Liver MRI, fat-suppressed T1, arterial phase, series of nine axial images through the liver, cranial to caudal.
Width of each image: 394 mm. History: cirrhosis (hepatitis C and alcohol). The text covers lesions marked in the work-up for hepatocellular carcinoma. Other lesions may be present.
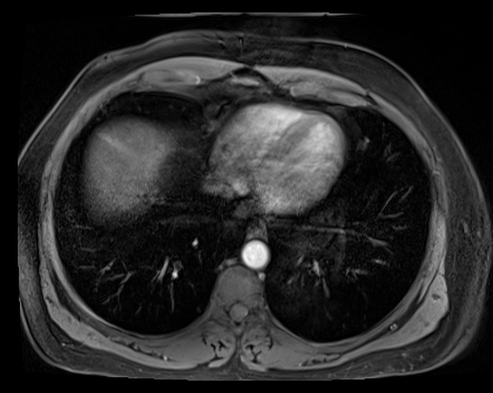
Image 1
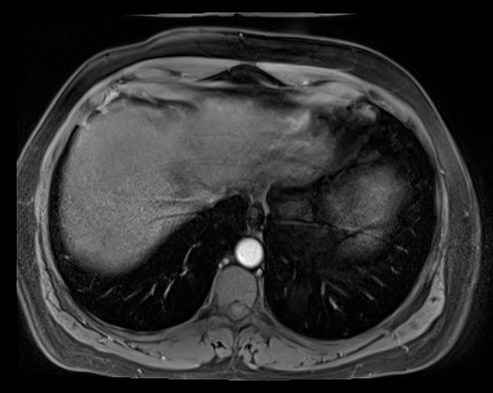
Image 2
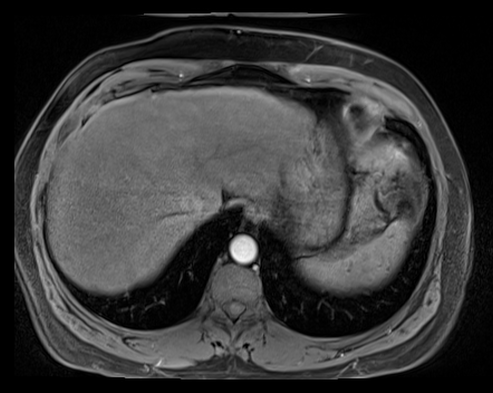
Image 3
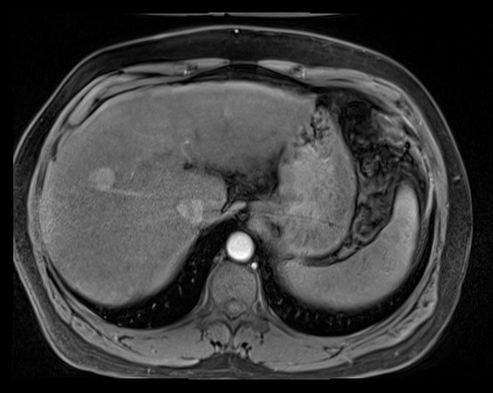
Image 4: An observation in segment VIII enhances more than the liver in the arterial phase.
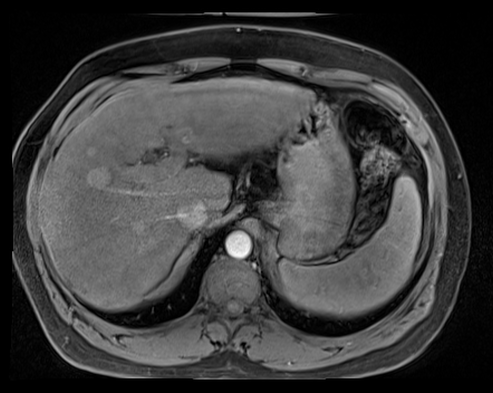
Image 5: The observation in segment VIII is seen again. A segment V observation shows faint arterial phase hyperenhancement. An 11 mm segment VI observation is hyperenhancing in the arterial phase.
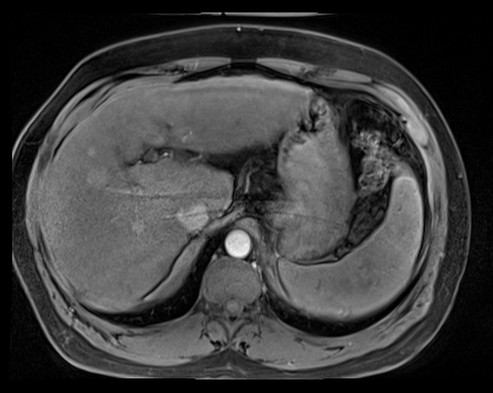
Image 6: The observation in segment VIII is seen again. The observation in segment V is seen again. The observation in segment VI is seen again.
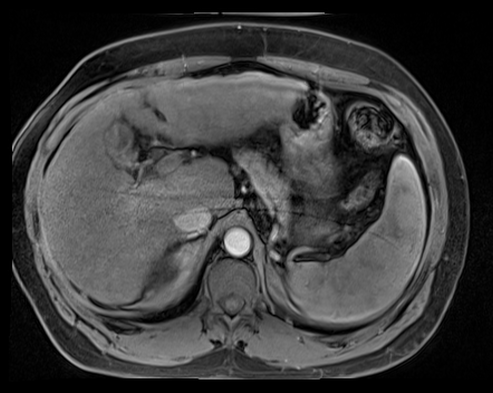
Image 7
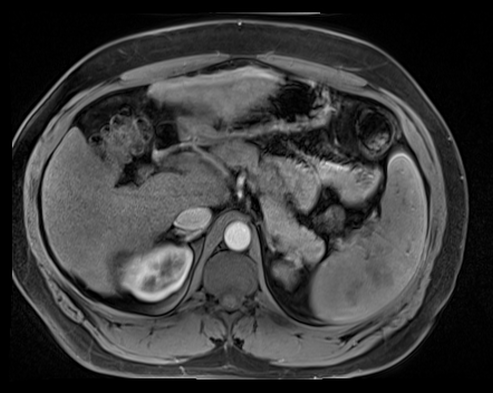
Image 8
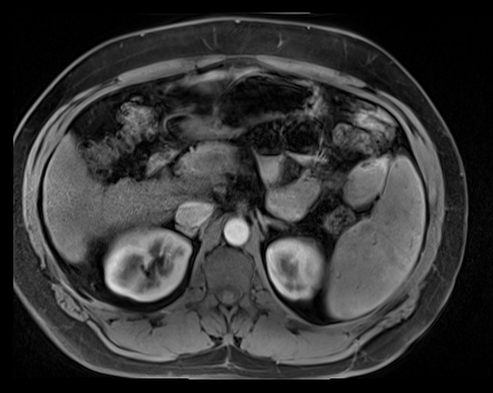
Image 9
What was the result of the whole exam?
Marked on the whole exam (three): observation of 11 mm in segment VI, LR-3, presumed dysplastic nodule; segment V observation, LR-3, presumed dysplastic nodule; observation in segment VIII, LR-5, HCC by imaging. Single tumor, early stage by the Barcelona criteria. The radiologist recorded moderate cirrhotic distortion.